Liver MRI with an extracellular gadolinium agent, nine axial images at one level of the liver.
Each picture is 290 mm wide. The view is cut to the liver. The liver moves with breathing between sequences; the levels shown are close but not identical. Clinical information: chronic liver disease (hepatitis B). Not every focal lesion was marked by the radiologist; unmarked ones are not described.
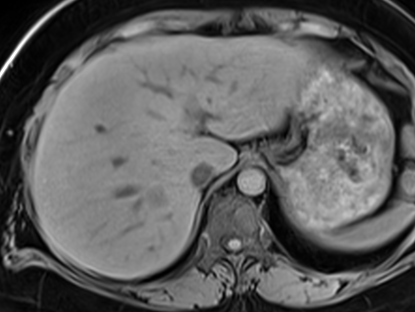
1. Pre-contrast T1 with fat suppression. A lesion of 21 mm in segment VII has low signal on pre-contrast T1.
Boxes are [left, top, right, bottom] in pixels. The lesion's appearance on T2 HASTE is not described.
Position of the lesion: [147, 185, 167, 208].
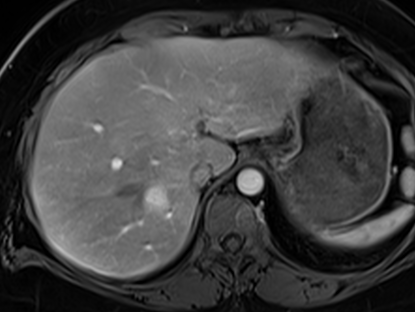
2. Arterial phase T1 with fat suppression. The lesion shows arterial phase hyperenhancement. Bounding box of the lesion: [144, 185, 168, 212].
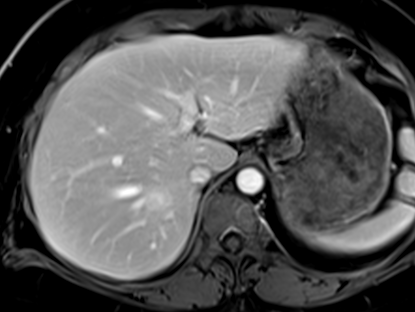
3. T1 fat-sat after contrast, portal venous phase. The lesion is brighter than the liver in the portal venous phase and has no enhancing capsule. Bounding box of the lesion: [144, 185, 171, 212].
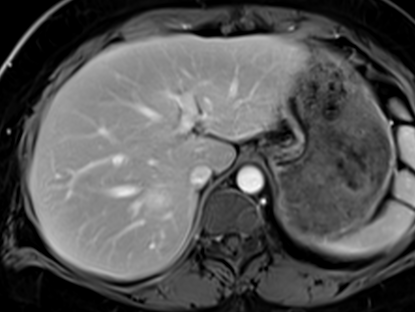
4. Fat-suppressed T1, delayed phase. The lesion is brighter than the liver in the delayed phase. Position of the lesion: [146, 191, 169, 208].
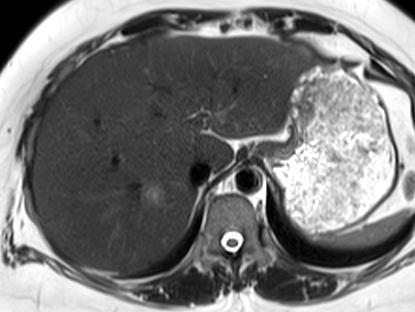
5. Single-shot T2 without fat suppression.
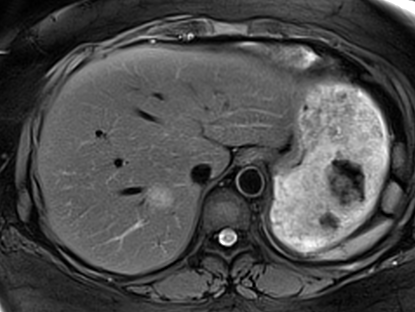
6. T2 with fat suppression. The lesion is hyperintense on T2. The lesion lies within [146, 182, 173, 208].
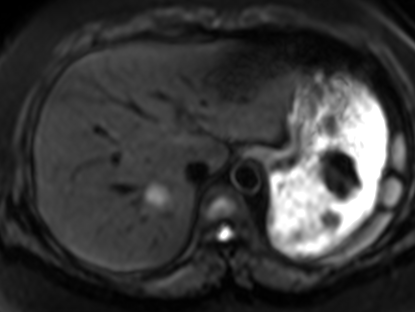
7. Diffusion-weighted, low b-value (b = 50). Position of the lesion: [146, 189, 167, 209].
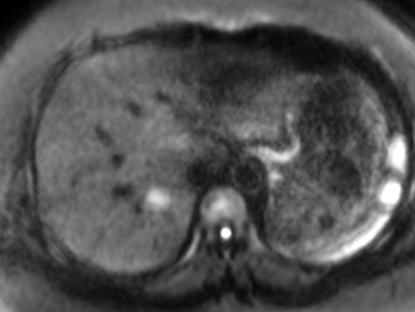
8. DWI at high b-value, b800. The lesion is brighter than the liver on high b-value diffusion. Position of the lesion: [146, 189, 167, 209].
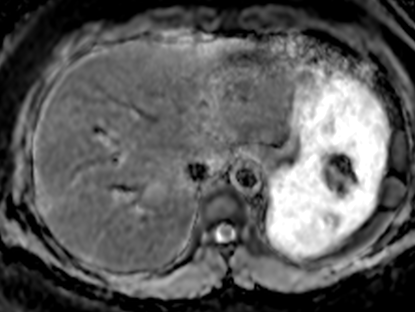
9. ADC map. The lesion can be seen on the ADC map. Position of the lesion: [144, 183, 163, 205].
The radiologist also recorded washout, which is hard to see on these images. Major features: arterial phase hyperenhancement and washout. LR-5, definitely HCC. Tissue diagnosis: well differentiated HCC.